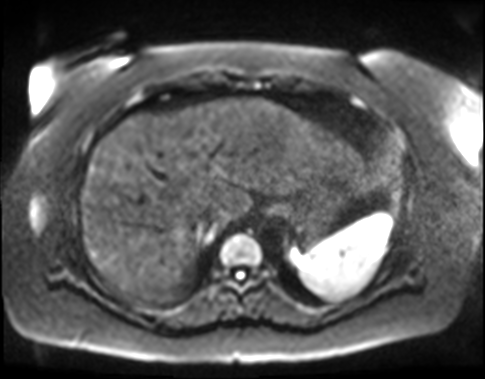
MRI abdomen, liver protocol, axial slice.
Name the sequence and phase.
Diffusion-weighted, high b-value, b800.
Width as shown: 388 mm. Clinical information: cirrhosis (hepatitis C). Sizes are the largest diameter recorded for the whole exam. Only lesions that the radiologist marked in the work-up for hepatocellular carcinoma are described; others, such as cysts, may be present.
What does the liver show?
This patient had no HCC.